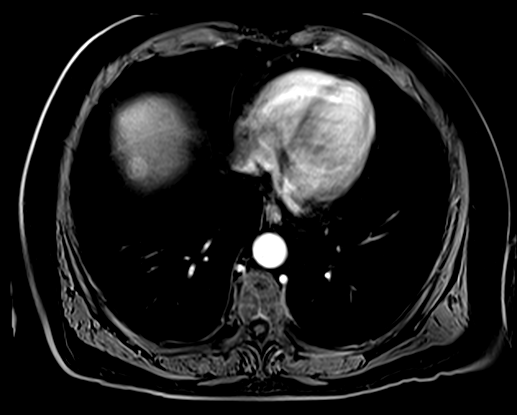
Liver MRI, T1 fat-sat after contrast, portal venous phase, seven axial slices through the liver from superior to inferior.
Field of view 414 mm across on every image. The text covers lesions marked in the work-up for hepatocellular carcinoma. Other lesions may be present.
1. A lesion of 19 mm in segment VIII is brighter than the liver in the portal venous phase and shows no capsule.
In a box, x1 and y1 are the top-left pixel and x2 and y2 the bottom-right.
Position of the lesion in segment VIII: x1=130 y1=157 x2=145 y2=179.
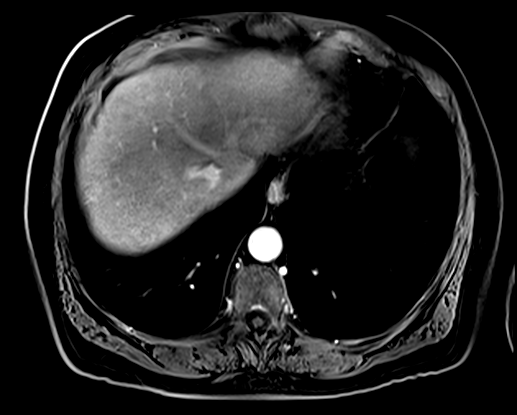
2.
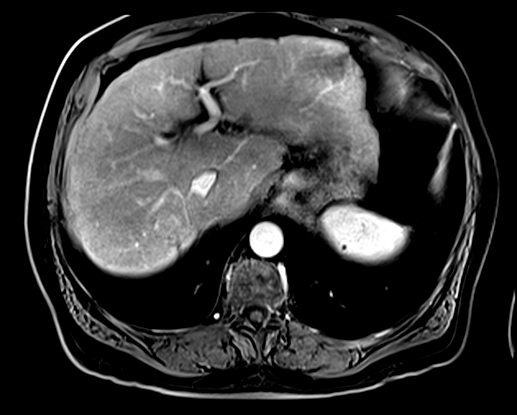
3. A 28 mm lesion in segment VII has nearly the same signal as the liver in the portal venous phase and has no enhancing capsule. Position of the 28 mm lesion in segment VII: x1=156 y1=210 x2=176 y2=235.
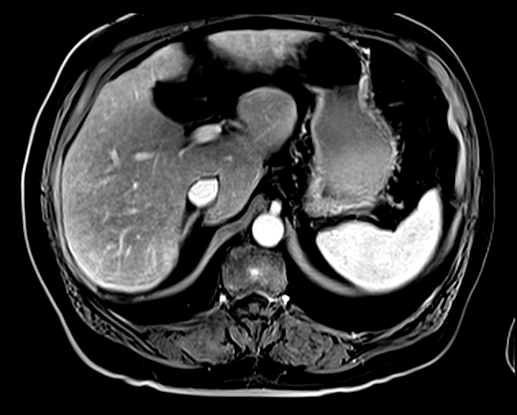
4. A 12 mm lesion in segment III has nearly the same signal as the liver in the portal venous phase and has no enhancing capsule. Position of the lesion in segment III: x1=274 y1=39 x2=283 y2=55.
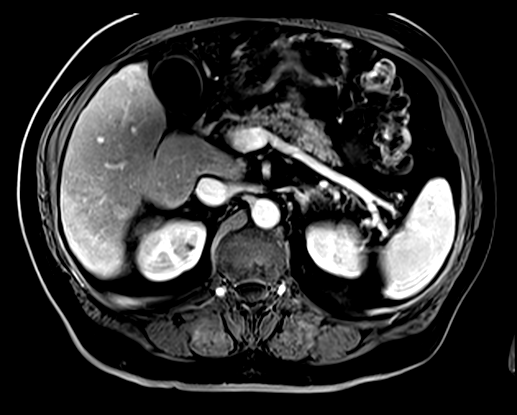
5. A lesion of 12 mm in segment VI has nearly the same signal as the liver in the portal venous phase and has no enhancing capsule. The lesion in segment VI lies within x1=114 y1=205 x2=125 y2=216.
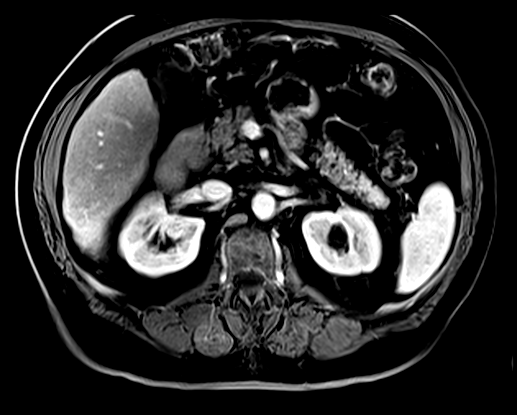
6.
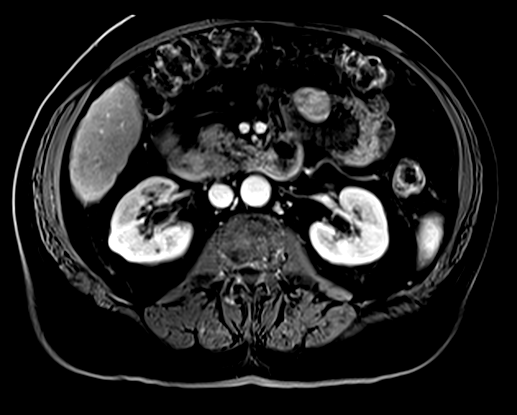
7.
Findings: The lesion of 12 mm in segment VII is not visible in the portal venous phase.
Conclusion: Five lesions marked on this exam: lesion of 19 mm in segment VIII, LR-4, presumed dysplastic nodule; lesion of 12 mm in segment VI, LR-5, HCC by imaging; 12 mm segment VII lesion, LR-3, presumed dysplastic nodule; lesion of 28 mm in segment VII, LR-5, biopsy-proven HCC; 12 mm lesion in segment III, LR-5, HCC by imaging. Recorded pattern: multiple tumors; Barcelona criteria: beyond early stage. The liver is cirrhotic. The radiologist recorded extensive cirrhotic distortion and varices as a sign of portal hypertension.